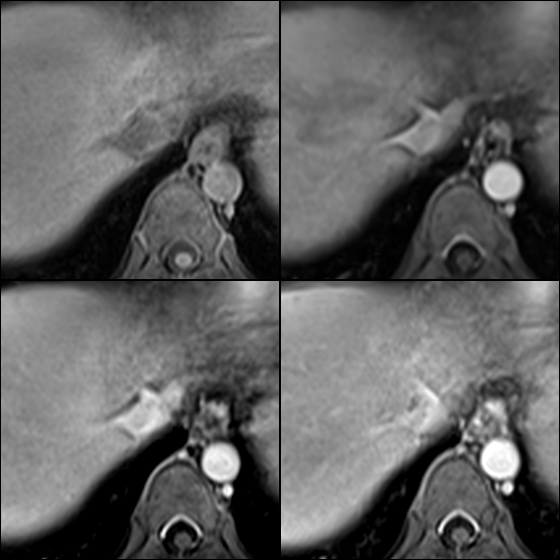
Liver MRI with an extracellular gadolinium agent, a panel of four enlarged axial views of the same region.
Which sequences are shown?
Top row, left to right: pre-contrast T1; early post-contrast T1. Bottom row: portal venous phase; delayed phase.
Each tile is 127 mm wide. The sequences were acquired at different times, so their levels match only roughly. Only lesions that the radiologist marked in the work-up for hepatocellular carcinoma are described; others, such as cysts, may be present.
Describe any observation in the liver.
No HCC was found on this exam. The liver is cirrhotic.